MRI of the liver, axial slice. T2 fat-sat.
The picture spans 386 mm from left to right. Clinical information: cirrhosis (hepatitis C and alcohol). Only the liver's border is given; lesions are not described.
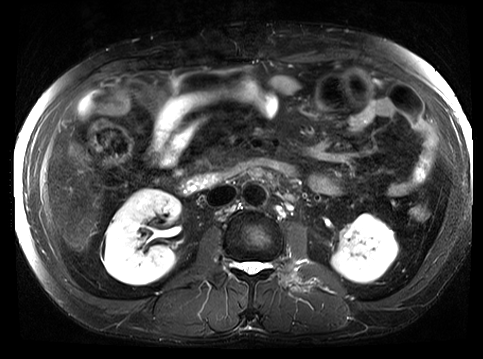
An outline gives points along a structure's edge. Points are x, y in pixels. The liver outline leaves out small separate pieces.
Liver outline: 62,133 70,138 75,144 81,161 84,179 90,193 97,203 97,212 91,230 85,242 81,245 75,245 66,238 55,220 51,207 50,194 53,154 55,152 58,137.